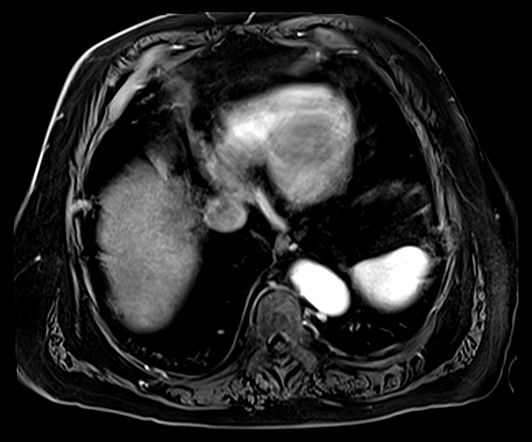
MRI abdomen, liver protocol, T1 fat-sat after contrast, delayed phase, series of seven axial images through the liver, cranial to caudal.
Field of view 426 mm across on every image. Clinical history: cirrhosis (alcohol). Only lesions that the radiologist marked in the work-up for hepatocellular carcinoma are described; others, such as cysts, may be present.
Image 1 of 7
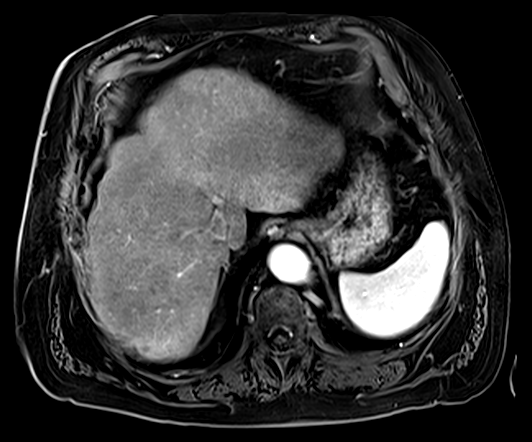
Image 2 of 7
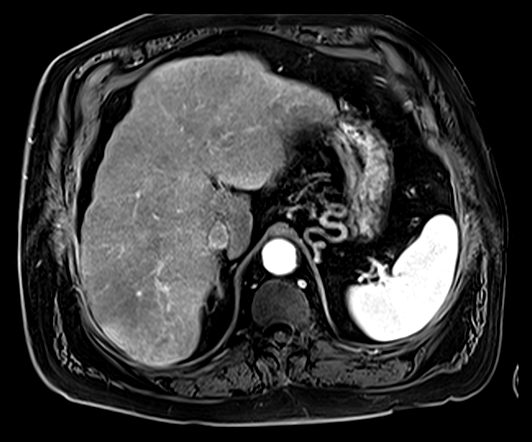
Image 3 of 7
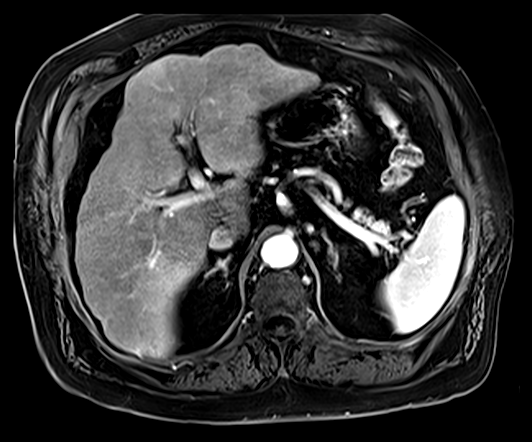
Image 4 of 7
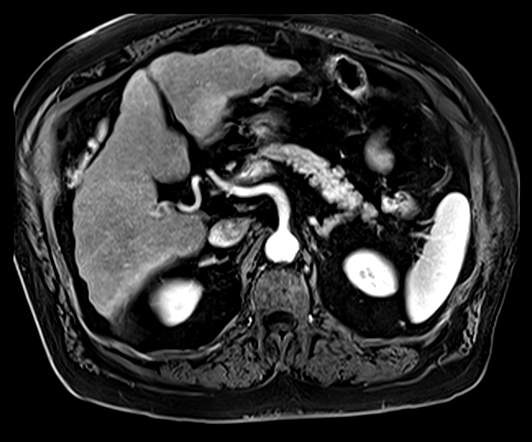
Image 5 of 7
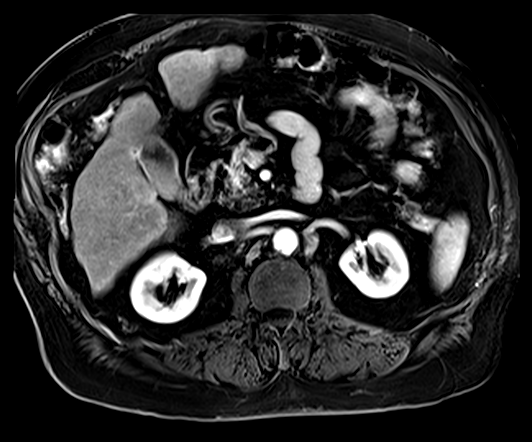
Image 6 of 7
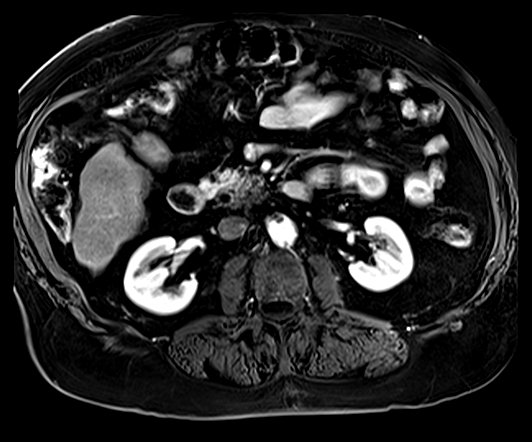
Image 7 of 7
Impression: This patient had no HCC.